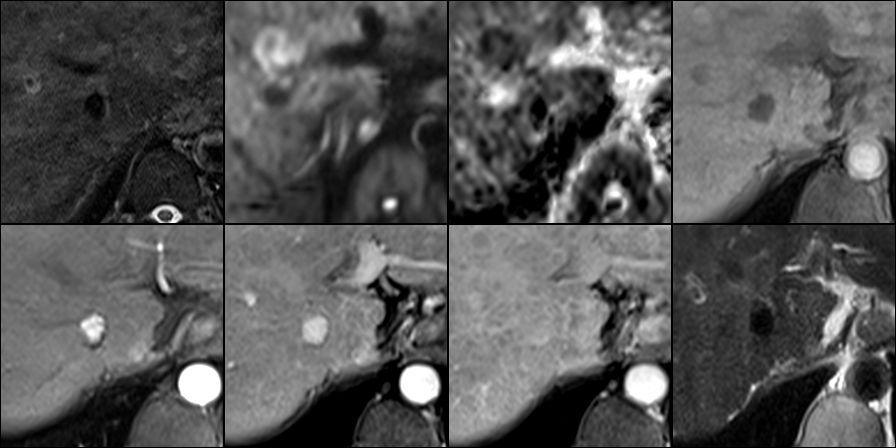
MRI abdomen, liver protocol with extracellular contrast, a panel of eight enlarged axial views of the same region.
Tiles from left to right. Upper row: fat-suppressed T2; high-b DWI; ADC map; pre-contrast T1. Lower row: arterial phase; portal venous phase; delayed phase; T2 HASTE.
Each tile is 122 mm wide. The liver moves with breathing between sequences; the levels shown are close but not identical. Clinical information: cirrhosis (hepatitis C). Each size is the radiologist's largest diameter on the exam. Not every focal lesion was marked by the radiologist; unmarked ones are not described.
This image shows a lesion of 17 mm in segment I. It is brighter than the liver on high b-value diffusion. It is visible on pre-contrast T1. It enhances more than the liver in the arterial phase. It stays brighter than the liver in the portal venous phase (no washout). It is about isointense to the liver in the delayed phase and has an enhancing capsule. Washout in the delayed phase was recorded for this lesion and is subtle at most on these views.
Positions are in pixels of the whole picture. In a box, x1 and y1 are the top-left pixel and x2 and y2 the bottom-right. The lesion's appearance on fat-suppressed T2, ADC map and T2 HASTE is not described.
On the pre-contrast T1 tile, the lesion lies within x1=803 y1=125 x2=824 y2=141. Position of the lesion on the portal venous phase tile: x1=354 y1=345 x2=375 y2=366. Major LI-RADS features recorded: arterial phase hyperenhancement, washout and an enhancing capsule. LI-RADS LR-5. HCC by imaging criteria.